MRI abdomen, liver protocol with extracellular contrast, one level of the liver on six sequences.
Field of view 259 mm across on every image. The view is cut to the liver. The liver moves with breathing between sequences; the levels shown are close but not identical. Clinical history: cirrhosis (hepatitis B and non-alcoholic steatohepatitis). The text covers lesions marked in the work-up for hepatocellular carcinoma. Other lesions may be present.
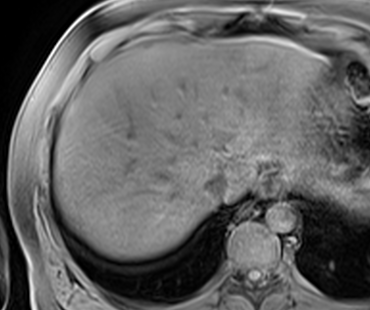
(1/6) Unenhanced T1 fat-sat.
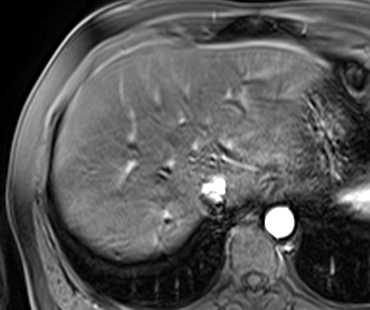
(2/6) Arterial phase T1 with fat suppression.
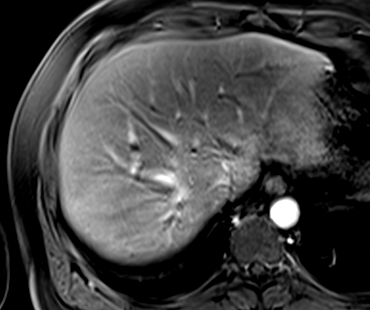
(3/6) Portal venous phase T1 with fat suppression.
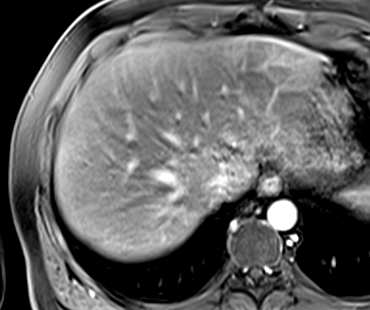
(4/6) Delayed phase T1 with fat suppression.
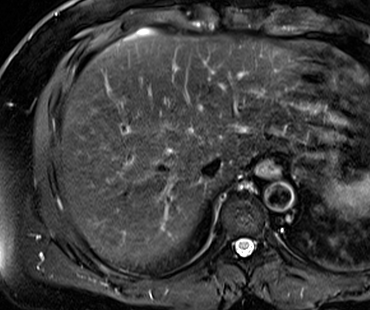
(5/6) Fat-suppressed T2.
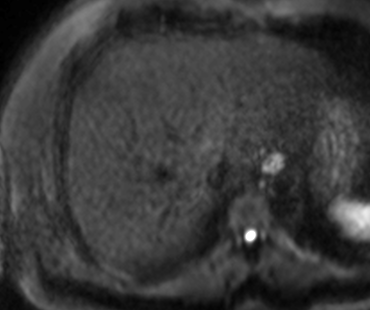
(6/6) DWI at high b-value (b = 600 s/mm²).
Conclusion: No hepatocellular carcinoma was diagnosed in this patient.